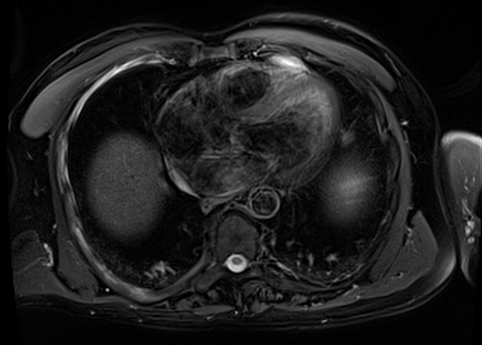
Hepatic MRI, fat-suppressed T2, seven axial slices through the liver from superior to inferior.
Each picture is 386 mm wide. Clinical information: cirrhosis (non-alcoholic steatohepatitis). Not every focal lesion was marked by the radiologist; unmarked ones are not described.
Image 1
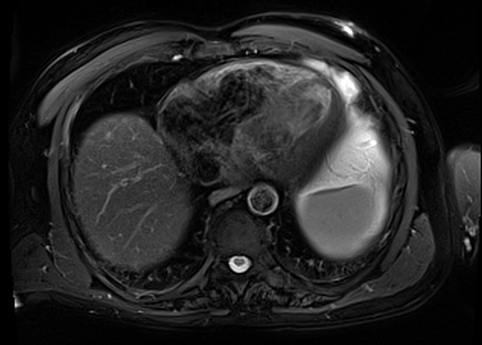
Image 2
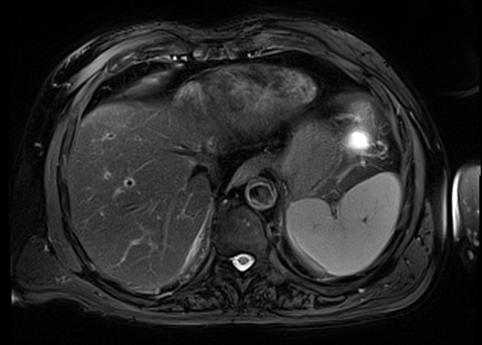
Image 3
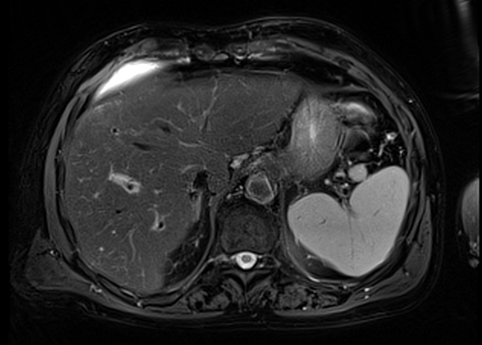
Image 4
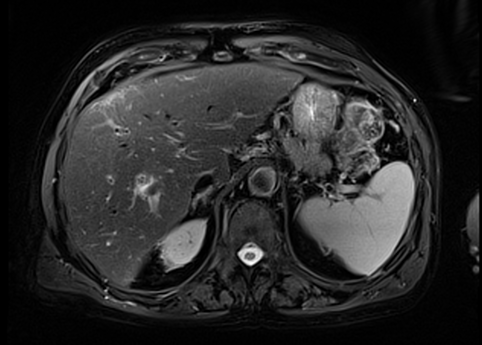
Image 5
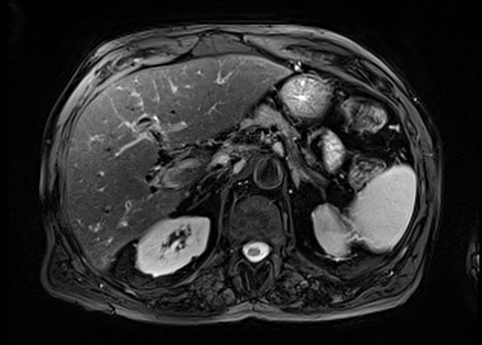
Image 6
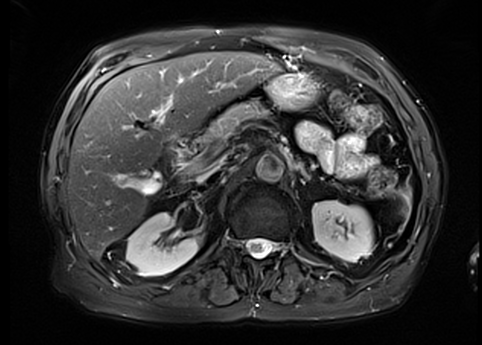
Image 7
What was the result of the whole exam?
No hepatocellular carcinoma was diagnosed in this patient.